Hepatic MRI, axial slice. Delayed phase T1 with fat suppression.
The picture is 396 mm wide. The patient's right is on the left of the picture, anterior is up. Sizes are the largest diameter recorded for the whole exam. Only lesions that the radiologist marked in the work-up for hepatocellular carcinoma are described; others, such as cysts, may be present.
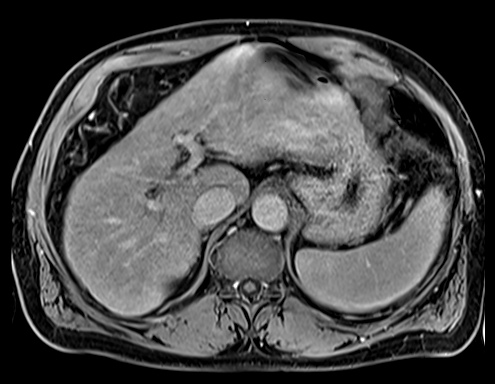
{"findings": "There is a 2.1 cm observation in segment 6. It is partly darker than the liver in the delayed phase (subtle washout) and has an enhancing capsule.",
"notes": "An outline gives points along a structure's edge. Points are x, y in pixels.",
"position": "The outline of the observation runs through 173,188 176,188 183,196 183,203 181,208 178,210 170,209 167,207 164,201 164,194 168,191 171,191.", "impression": "With all sequences, the radiologist's category is LI-RADS category LR-5 (definitely HCC). Biopsy showed well differentiated hepatocellular carcinoma."}